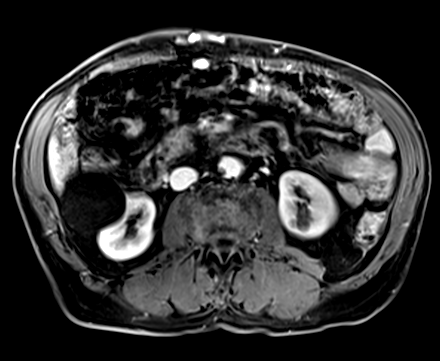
Liver MRI, axial image.
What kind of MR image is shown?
Fat-suppressed T1, portal venous phase.
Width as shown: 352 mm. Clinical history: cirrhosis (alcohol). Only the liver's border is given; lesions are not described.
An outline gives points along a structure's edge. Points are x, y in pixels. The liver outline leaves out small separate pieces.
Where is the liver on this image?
The liver's border passes through 69,95 72,95 71,101 67,109 61,115 74,136 74,159 73,167 65,178 61,192 58,193 53,187 47,164 49,136 53,121.